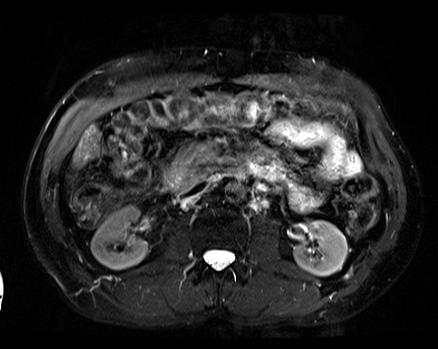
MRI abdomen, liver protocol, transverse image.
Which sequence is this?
T2 fat-sat.
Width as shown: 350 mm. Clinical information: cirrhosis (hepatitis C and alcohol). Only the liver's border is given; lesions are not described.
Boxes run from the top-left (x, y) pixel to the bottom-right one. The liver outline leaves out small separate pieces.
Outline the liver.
Bounding box of the liver: (74, 126) to (99, 166).